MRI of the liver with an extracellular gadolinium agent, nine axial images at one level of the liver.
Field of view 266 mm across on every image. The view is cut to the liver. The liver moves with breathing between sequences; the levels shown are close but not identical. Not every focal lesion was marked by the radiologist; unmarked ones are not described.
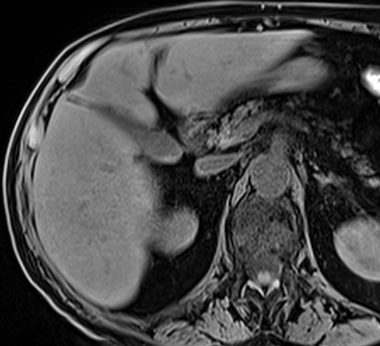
(1/9) Fat-suppressed T1 before contrast.
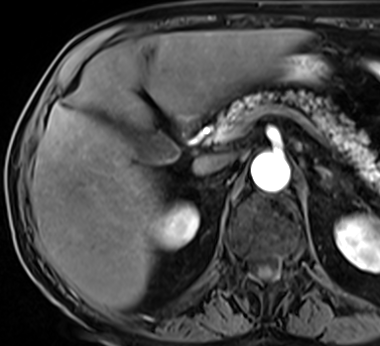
(2/9) Arterial phase T1 with fat suppression.
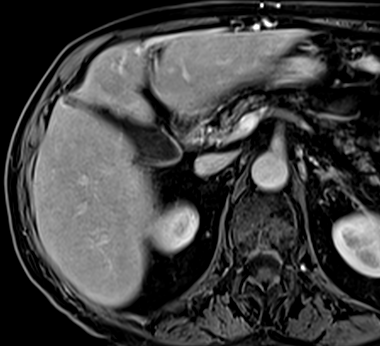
(3/9) Portal venous phase T1 with fat suppression.
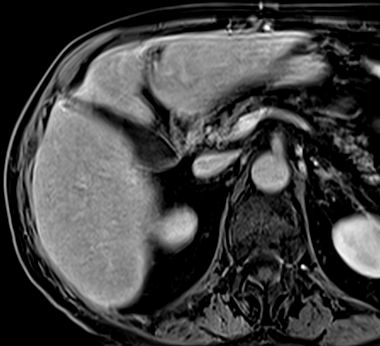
(4/9) Delayed phase T1 with fat suppression.
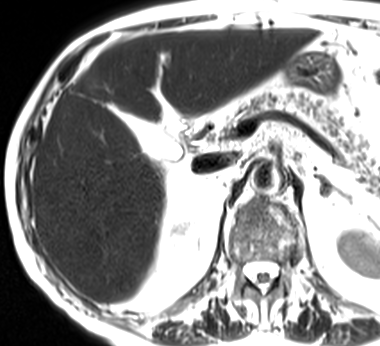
(5/9) Single-shot T2 without fat suppression.
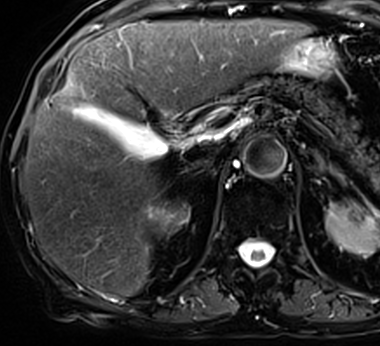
(6/9) T2 fat-sat.
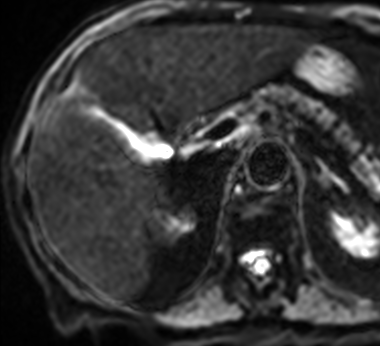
(7/9) DWI at low b-value (b = 50).
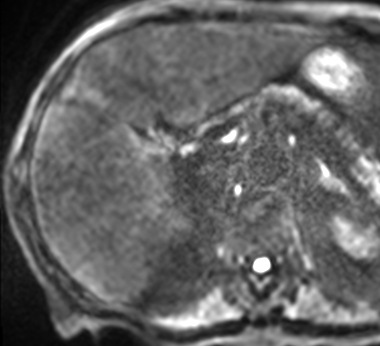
(8/9) Diffusion-weighted, high b-value (b = 800).
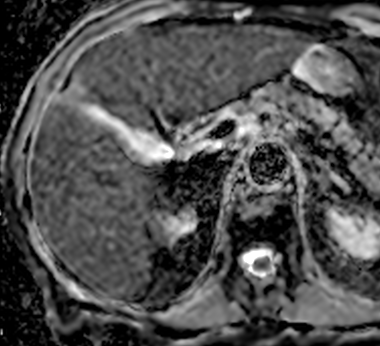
(9/9) ADC map.
No HCC was found on this exam. Known cirrhosis.